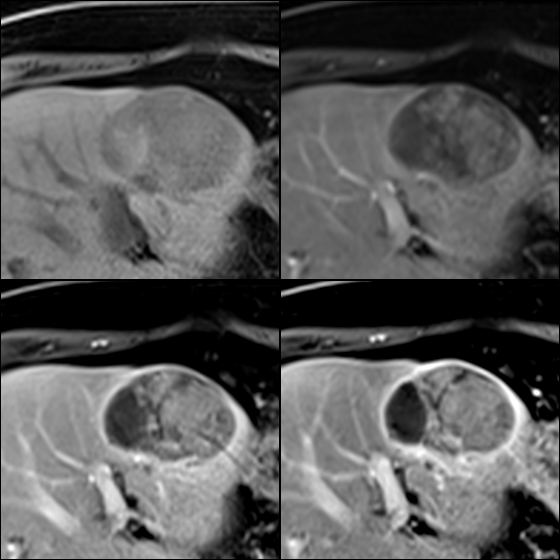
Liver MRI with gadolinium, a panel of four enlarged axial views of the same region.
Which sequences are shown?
Tiles from left to right. Upper row: pre-contrast T1; arterial phase. Lower row: portal venous phase; delayed phase.
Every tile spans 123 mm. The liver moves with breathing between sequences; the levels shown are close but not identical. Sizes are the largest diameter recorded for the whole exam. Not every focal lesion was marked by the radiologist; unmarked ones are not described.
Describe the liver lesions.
This image shows an observation of 62 mm in segments II and III. It is hypointense on pre-contrast T1. It is darker than the liver in the arterial phase. It shows washout in the portal venous phase. It shows washout in the delayed phase and has an enhancing capsule. The radiologist also recorded arterial phase hyperenhancement, which is hard to see on these views.
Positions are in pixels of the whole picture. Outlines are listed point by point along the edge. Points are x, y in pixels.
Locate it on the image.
On the arterial phase tile, the outline of the observation runs through 437,86 465,87 513,113 519,132 519,154 506,172 478,186 458,188 427,173 412,172 392,159 386,143 392,118 410,97. Outline of the observation on the pre-contrast T1 tile: 150,86 187,86 230,109 242,132 245,147 242,161 208,184 179,190 156,176 124,170 112,152 109,131 121,106.
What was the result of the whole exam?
62 mm observation in segments II and III. Major LI-RADS features recorded: arterial phase hyperenhancement, washout and an enhancing capsule. Further features on the exam: mosaic architecture and necrosis. LI-RADS LR-5. HCC by imaging criteria.